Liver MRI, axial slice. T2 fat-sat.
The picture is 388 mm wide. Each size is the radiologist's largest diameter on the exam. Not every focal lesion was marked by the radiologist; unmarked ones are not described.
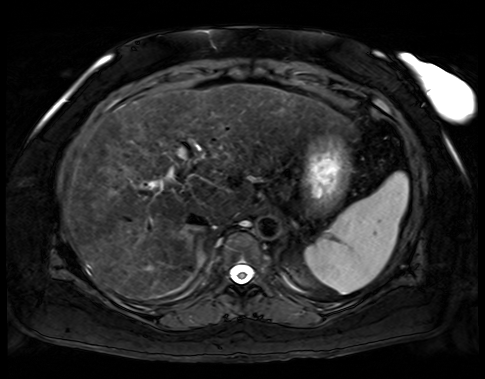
Conclusion: This patient had no HCC. Background: cirrhosis.